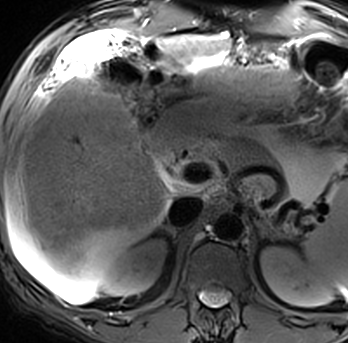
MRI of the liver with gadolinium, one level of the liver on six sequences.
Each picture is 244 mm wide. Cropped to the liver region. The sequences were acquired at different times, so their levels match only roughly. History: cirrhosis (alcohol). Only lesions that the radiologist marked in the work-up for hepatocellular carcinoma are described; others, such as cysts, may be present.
Image 1: T2 fat-sat. The 18 mm segment 5 nodule cannot be told from the liver on T2.
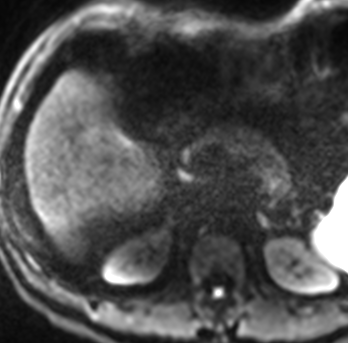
Image 2: DWI at high b-value (b = 800 s/mm²). The nodule is mildly hyperintense on high b-value diffusion.
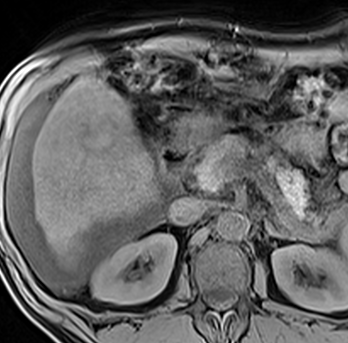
Image 3: Unenhanced T1 fat-sat. The nodule is slightly brighter than the liver on pre-contrast T1.
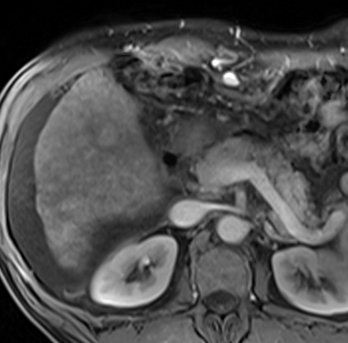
Image 4: Fat-suppressed T1, arterial phase. The nodule is hyperintense in the arterial phase.
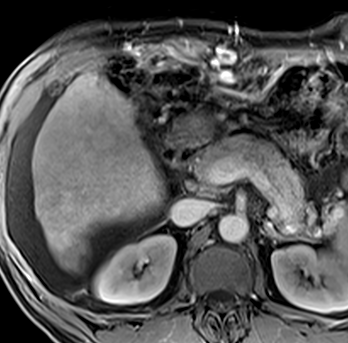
Image 5: Fat-suppressed T1, portal venous phase. The nodule has nearly the same signal as the liver in the portal venous phase.
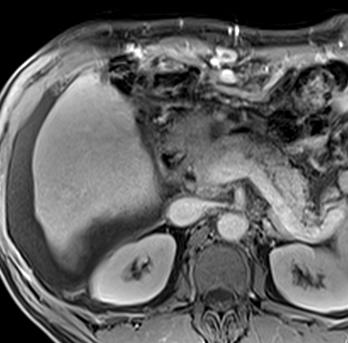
Image 6: Fat-suppressed T1, delayed phase. The nodule is darker than the liver in the delayed phase (washout).
The radiologist also recorded an enhancing capsule. Major features: arterial phase hyperenhancement, washout and an enhancing capsule. LR-5 (definitely HCC). HCC by imaging criteria.